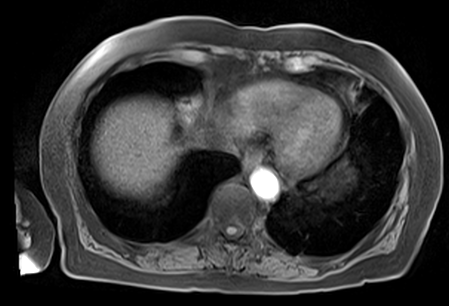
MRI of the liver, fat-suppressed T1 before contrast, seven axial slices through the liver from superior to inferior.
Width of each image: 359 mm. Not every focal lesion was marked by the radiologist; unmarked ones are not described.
1.
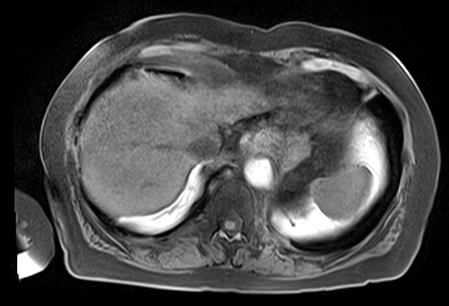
2.
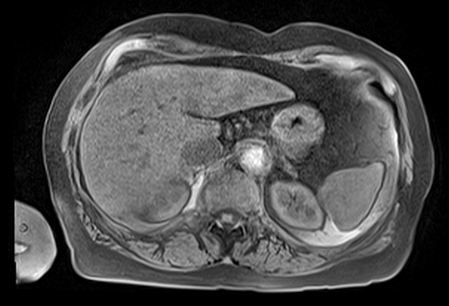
3.
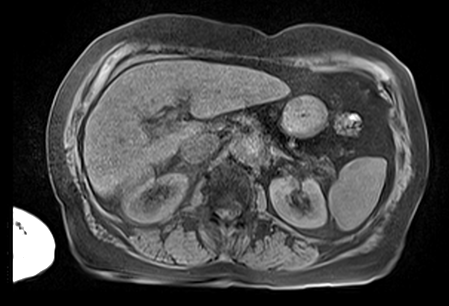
4.
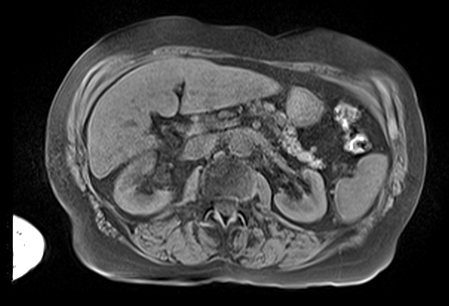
5.
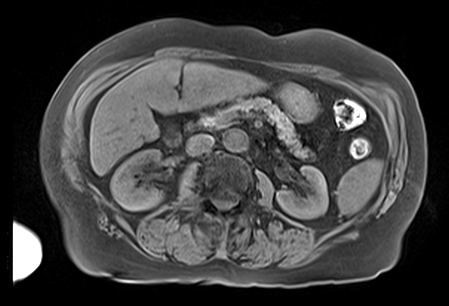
6. A lesion of 14 mm in segment 4 is mildly hyperintense on pre-contrast T1.
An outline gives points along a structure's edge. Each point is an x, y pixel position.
Outline of the lesion: (171, 72) (176, 72) (178, 74) (177, 84) (172, 84) (167, 78).
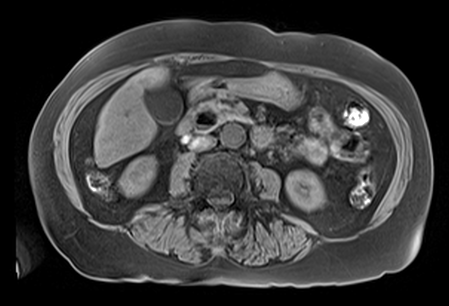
7.
- Impression: Marked on the whole exam (one): 14 mm segment 4 lesion, LR-5, biopsy-proven HCC. Recorded pattern: single tumor; Barcelona criteria: very early stage. Chronic liver disease without cirrhosis. The radiologist recorded no cirrhotic distortion.